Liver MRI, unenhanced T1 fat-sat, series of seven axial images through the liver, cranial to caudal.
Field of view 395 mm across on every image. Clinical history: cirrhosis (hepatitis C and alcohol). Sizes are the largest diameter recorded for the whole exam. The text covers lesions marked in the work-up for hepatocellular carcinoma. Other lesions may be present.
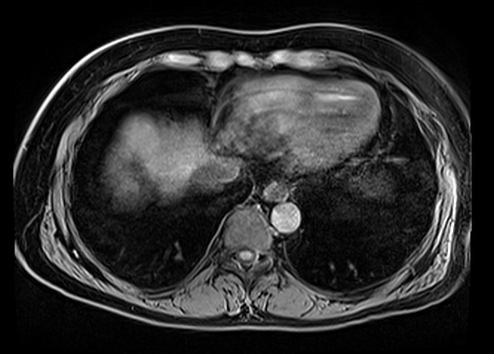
Image 1
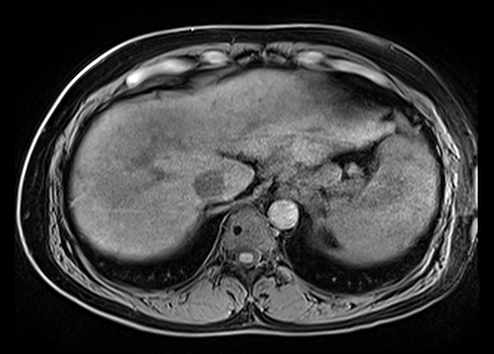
Image 2: A 37 mm mass in segment 2 has nearly the same signal as the liver on pre-contrast T1.
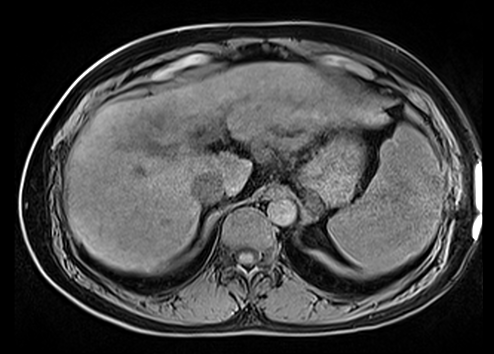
Image 3
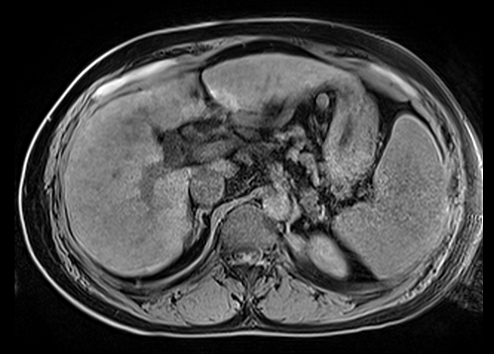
Image 4
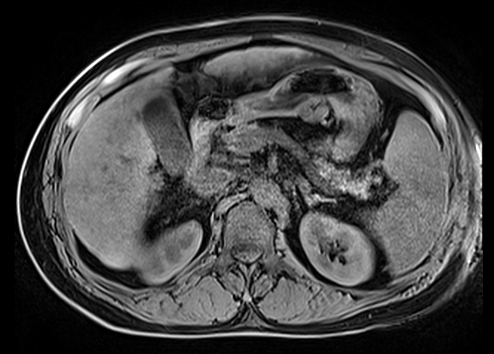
Image 5
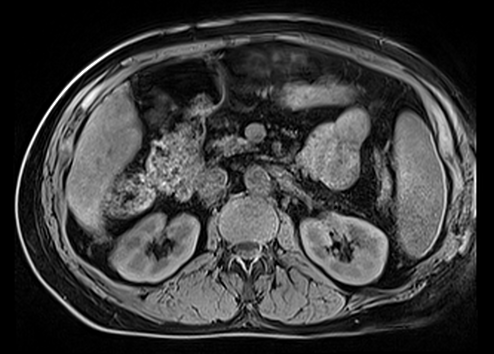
Image 6
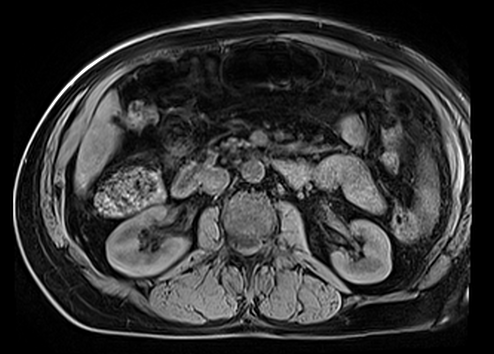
Image 7
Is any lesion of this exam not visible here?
The nodule of 12 mm in segment 5 cannot be told from the liver on pre-contrast T1. The 12 mm nodule in segment 4 cannot be told from the liver on pre-contrast T1. The nodule of 9 mm in segment 8 cannot be told from the liver on pre-contrast T1. The 6 mm nodule in segment 6 is not visible on pre-contrast T1.
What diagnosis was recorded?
Marked on the whole exam (five): 37 mm segment 2 mass, LR-5, HCC by imaging; 12 mm nodule in segment 4, LR-4, presumed dysplastic nodule; 6 mm nodule in segment 6, LR-4, presumed dysplastic nodule; 9 mm segment 8 nodule, LR-4, presumed dysplastic nodule; 12 mm nodule in segment 5, LR-5, HCC by imaging. Recorded pattern: multiple tumors; Barcelona criteria: beyond early stage. Background liver as recorded for the exam: mild cirrhotic distortion and varices as a sign of portal hypertension.